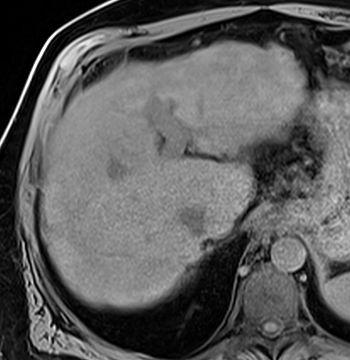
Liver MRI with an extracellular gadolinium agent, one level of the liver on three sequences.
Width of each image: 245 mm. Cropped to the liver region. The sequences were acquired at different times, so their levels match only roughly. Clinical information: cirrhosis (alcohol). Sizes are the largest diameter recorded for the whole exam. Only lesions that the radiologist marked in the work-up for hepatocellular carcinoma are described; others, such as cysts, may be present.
(1/3) Pre-contrast T1 with fat suppression.
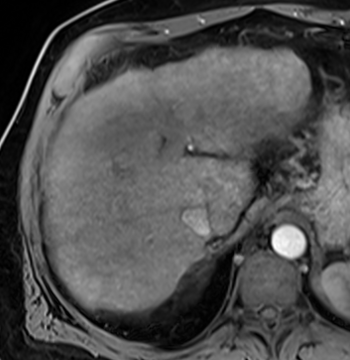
(2/3) T1 fat-sat after contrast, arterial phase.
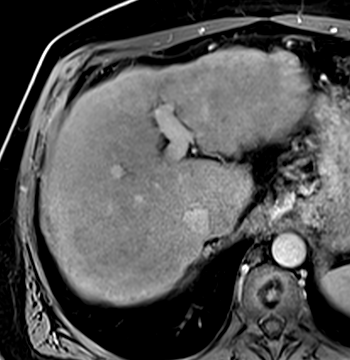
(3/3) Portal venous phase T1 with fat suppression.
IMPRESSION: This patient had no HCC.